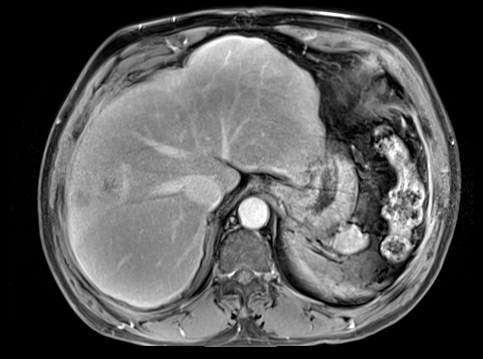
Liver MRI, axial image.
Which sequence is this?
Fat-suppressed T1, delayed phase.
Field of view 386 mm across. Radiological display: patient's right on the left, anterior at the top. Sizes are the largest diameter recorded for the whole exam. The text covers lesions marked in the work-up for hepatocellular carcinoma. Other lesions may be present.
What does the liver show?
A nodule of 21 mm in segment 8 is seen. It is darker than the liver in the delayed phase (washout). An enhancing capsule in the delayed phase was recorded for this lesion. There is a mass of 37 mm in segment 8. It is partly darker than the liver in the delayed phase (subtle washout) and is bordered by an enhancing capsule.
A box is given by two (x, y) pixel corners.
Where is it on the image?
Bounding box of the 21 mm nodule in segment 8: (69, 188)-(90, 209). Bounding box of the 37 mm mass in segment 8: (97, 169)-(124, 205).
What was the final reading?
Whole exam. The 21 mm nodule in segment 8: LR-5, HCC by imaging. The 37 mm mass in segment 8: LR-5, biopsy-proven HCC.